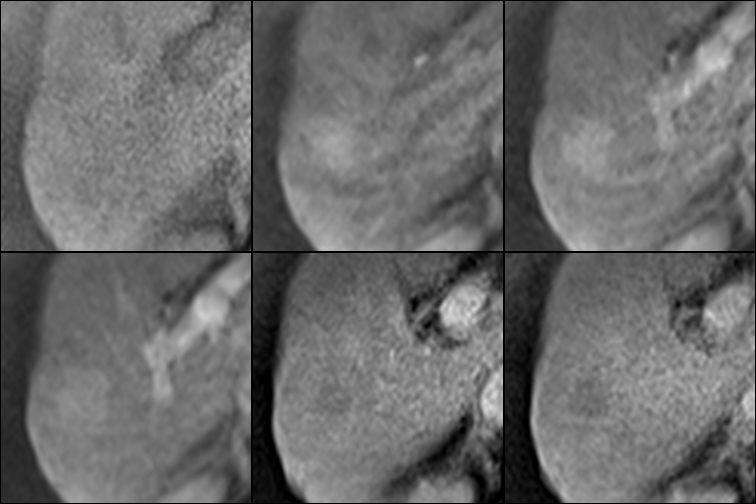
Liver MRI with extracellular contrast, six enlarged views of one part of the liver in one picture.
Top row, left to right: pre-contrast T1; arterial phase, first of three in one breath-hold; second of three arterial acquisitions. Bottom row: third of three arterial acquisitions; portal venous phase; delayed phase.
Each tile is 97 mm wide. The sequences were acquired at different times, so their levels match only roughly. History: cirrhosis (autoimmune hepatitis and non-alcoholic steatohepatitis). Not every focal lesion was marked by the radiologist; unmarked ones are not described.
Findings: This image shows a 1.5 cm segment VI lesion. It enhances more than the liver in the arterial phase. It is darker than the liver in the portal venous phase (washout) and has no enhancing capsule. It is darker than the liver in the delayed phase (washout). It has no correlate on pre-contrast T1.
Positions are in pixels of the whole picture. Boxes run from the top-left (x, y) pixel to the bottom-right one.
Position of the lesion on the portal venous phase tile: (320, 387) to (352, 413).
IMPRESSION: 1.5 cm segment VI lesion. Major LI-RADS features recorded: arterial phase hyperenhancement and washout. LI-RADS LR-5. HCC by imaging criteria.